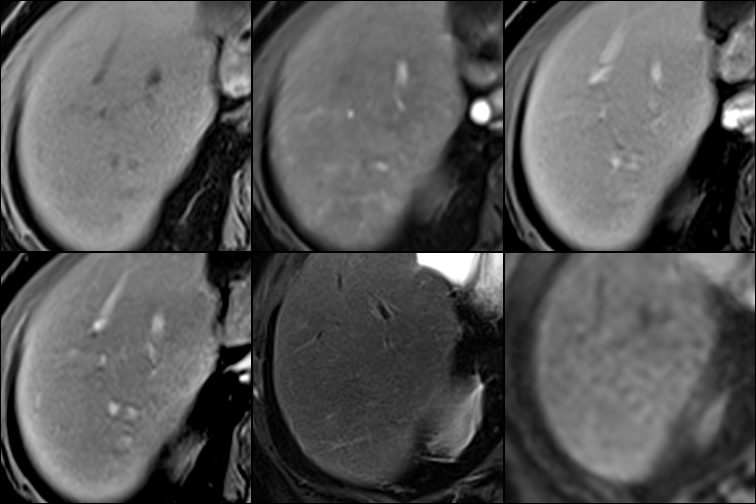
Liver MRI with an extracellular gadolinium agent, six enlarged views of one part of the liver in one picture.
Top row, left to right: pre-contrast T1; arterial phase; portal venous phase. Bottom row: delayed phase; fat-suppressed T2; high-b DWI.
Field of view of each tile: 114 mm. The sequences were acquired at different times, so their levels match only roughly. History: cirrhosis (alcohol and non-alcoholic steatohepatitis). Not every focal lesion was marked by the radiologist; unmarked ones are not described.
No hepatocellular carcinoma was diagnosed in this patient.